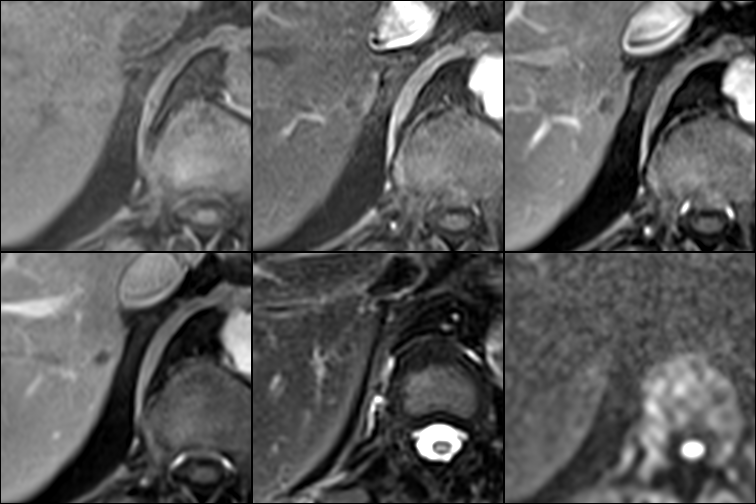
MRI of the liver with an extracellular gadolinium agent, six enlarged views of one part of the liver in one picture.
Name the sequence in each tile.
Top row, left to right: pre-contrast T1; arterial phase; portal venous phase. Bottom row: delayed phase; fat-suppressed T2; high-b DWI.
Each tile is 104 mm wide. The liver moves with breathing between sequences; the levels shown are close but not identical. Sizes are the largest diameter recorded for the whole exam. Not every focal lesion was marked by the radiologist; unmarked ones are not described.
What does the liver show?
A lesion of 12 mm in segment 6 is seen. It can be seen on pre-contrast T1. It has nearly the same signal as the liver in the arterial phase. It shows washout in the portal venous phase and is bordered by an enhancing capsule. It washes out in the delayed phase. It is not visible on high b-value diffusion. Arterial phase hyperenhancement was recorded for this lesion but is not obvious on these views.
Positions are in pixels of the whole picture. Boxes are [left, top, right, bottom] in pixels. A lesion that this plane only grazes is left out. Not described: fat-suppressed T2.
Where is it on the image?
Position of the lesion on the portal venous phase tile: [597, 93, 616, 118].
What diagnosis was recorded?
12 mm segment 6 lesion. Major features: arterial phase hyperenhancement, washout and an enhancing capsule. Further features on the exam: fat in the lesion. LR-5, definitely HCC. Diagnosed as hepatocellular carcinoma on imaging.